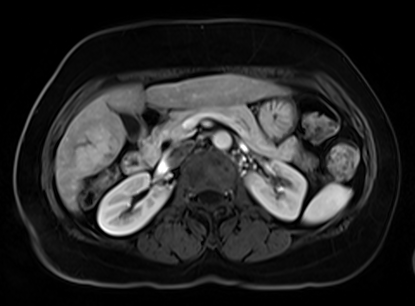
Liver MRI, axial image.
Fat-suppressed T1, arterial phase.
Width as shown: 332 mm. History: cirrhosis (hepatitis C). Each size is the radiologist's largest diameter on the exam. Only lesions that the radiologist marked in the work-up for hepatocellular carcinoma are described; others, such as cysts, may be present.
Findings: A lesion of 4.7 cm in segment 5 is seen. It shows arterial phase hyperenhancement.